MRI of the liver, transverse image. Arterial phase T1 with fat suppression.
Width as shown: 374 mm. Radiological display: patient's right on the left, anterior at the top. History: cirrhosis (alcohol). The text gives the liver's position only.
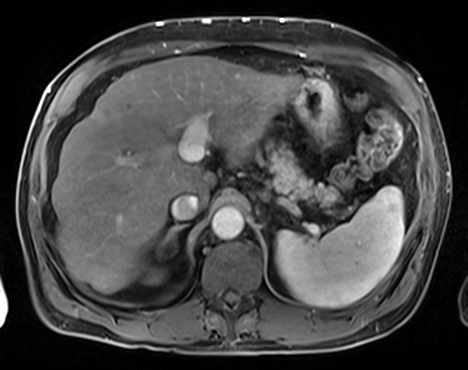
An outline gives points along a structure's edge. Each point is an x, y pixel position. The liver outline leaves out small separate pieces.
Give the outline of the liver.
The liver's border passes through (184, 59) (211, 59) (237, 69) (252, 71) (264, 76) (296, 77) (298, 78) (298, 83) (279, 103) (248, 150) (234, 163) (229, 162) (227, 152) (224, 149) (216, 147) (210, 141) (208, 116) (202, 113) (190, 116) (180, 136) (167, 151) (182, 162) (199, 163) (201, 165) (203, 172) (207, 177) (207, 192) (203, 206) (201, 206) (201, 197) (195, 191) (181, 190) (176, 193) (167, 202) (166, 221) (144, 250) (135, 264) (128, 280) (115, 289) (101, 291) (86, 280) (79, 279) (70, 269) (63, 254) (60, 237) (61, 217) (56, 205) (54, 190) (57, 178) (63, 169) (64, 153) (67, 142) (71, 133) (96, 112) (104, 96) (124, 77) (146, 66).